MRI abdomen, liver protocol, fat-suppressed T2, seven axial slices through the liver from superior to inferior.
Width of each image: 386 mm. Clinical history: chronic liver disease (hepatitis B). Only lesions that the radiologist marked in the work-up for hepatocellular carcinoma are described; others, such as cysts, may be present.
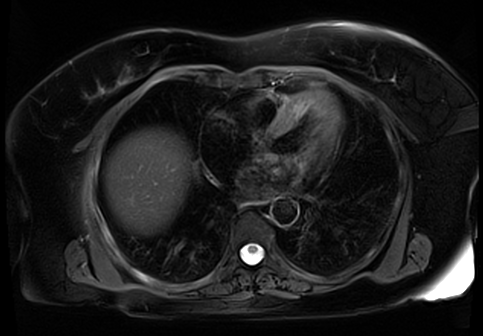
(1/7)
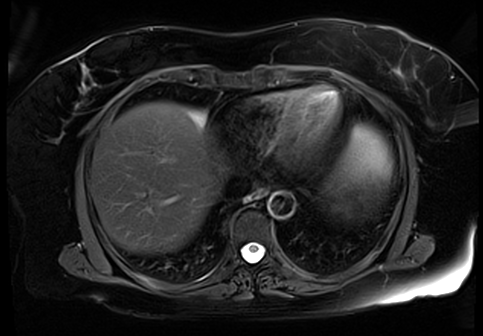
(2/7)
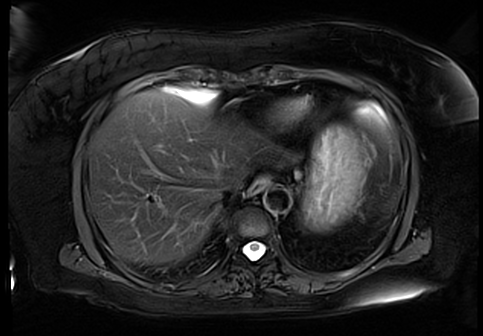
(3/7)
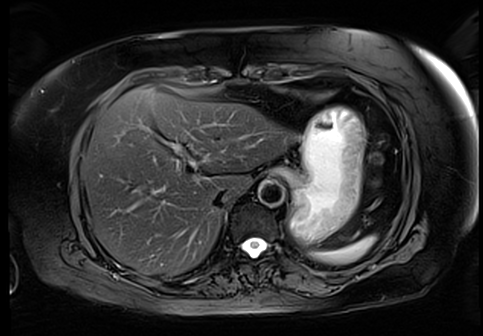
(4/7)
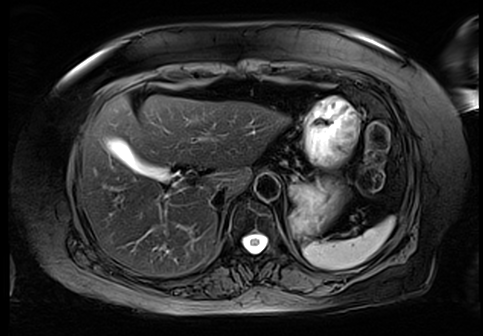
(5/7)
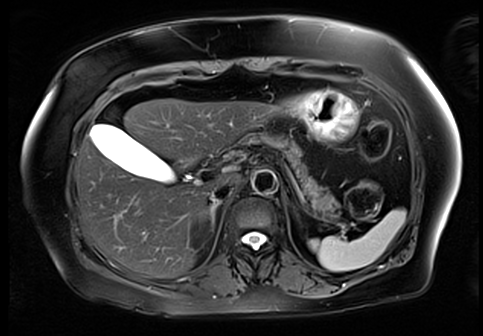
(6/7)
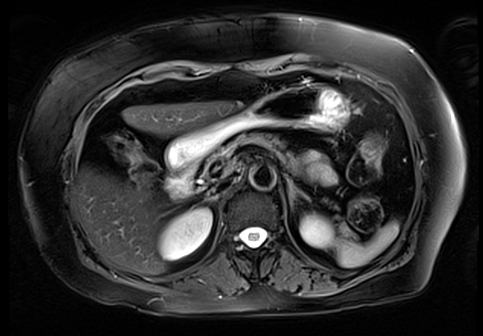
(7/7)
IMPRESSION: No hepatocellular carcinoma was diagnosed in this patient.